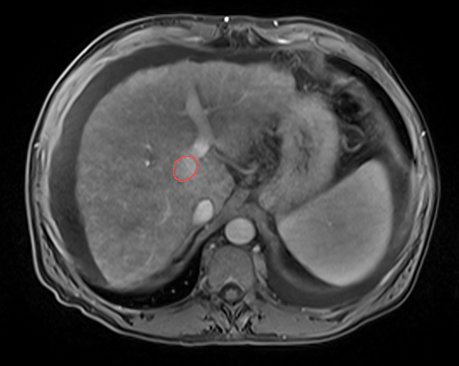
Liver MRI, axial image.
Arterial phase T1 with fat suppression.
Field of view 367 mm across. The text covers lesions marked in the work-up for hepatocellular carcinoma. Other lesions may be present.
Description: An observation of 24 mm in segment 8 is seen. It is brighter than the liver in the arterial phase. This slice passes off its center.
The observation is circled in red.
Impression: With all sequences, the radiologist's category is LR-5, definitely HCC. Biopsy: hepatocellular carcinoma.